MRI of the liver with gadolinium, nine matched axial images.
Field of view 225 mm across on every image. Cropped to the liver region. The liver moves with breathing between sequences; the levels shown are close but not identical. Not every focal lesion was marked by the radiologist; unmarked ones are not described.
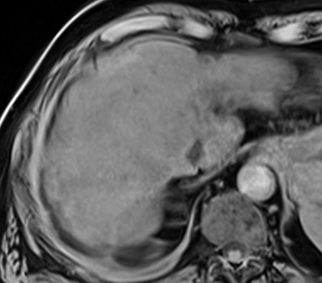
Image 1: Unenhanced T1 fat-sat.
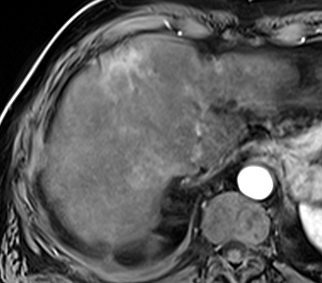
Image 2: T1 fat-sat after contrast, arterial phase.
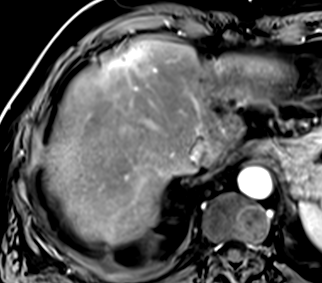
Image 3: Portal venous phase T1 with fat suppression.
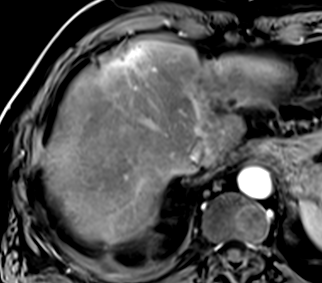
Image 4: Delayed phase T1 with fat suppression.
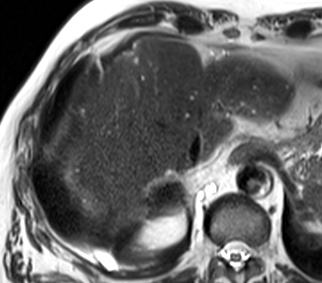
Image 5: Single-shot T2 without fat suppression.
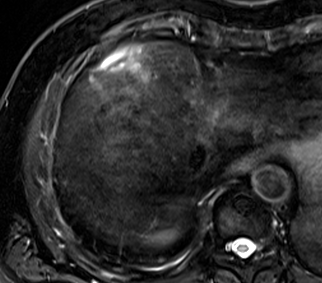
Image 6: T2 with fat suppression.
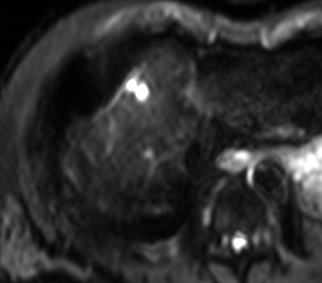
Image 7: Diffusion-weighted, low b-value, b50.
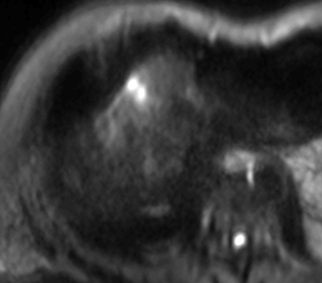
Image 8: Diffusion-weighted, high b-value (b = 600 s/mm²).
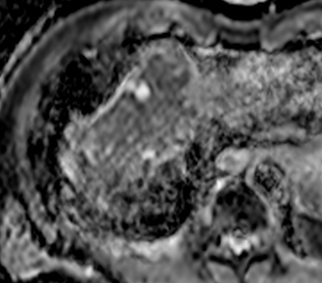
Image 9: ADC map.
IMPRESSION: No HCC was found on this exam. Known cirrhosis.